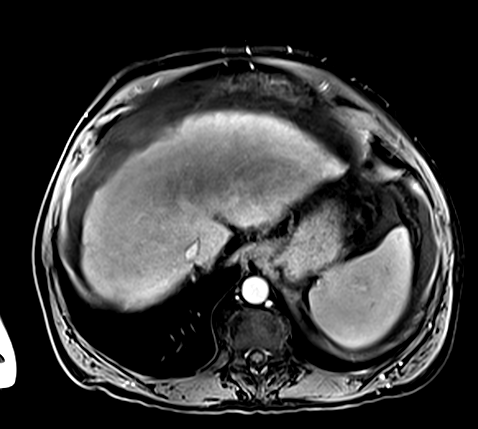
Liver MRI, transverse image.
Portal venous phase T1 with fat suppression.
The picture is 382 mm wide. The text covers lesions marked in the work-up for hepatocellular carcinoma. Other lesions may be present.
FINDINGS: There is a 15 mm lesion in segment VII. It is about isointense to the liver in the portal venous phase. It is cut away from its widest part here.
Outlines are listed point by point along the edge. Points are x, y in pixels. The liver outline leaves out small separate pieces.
Impression: Reading of the full exam: LI-RADS LR-5. Biopsy showed moderately differentiated hepatocellular carcinoma.
Liver outline: (232, 115) (262, 117) (270, 122) (288, 125) (304, 135) (342, 168) (335, 175) (322, 178) (298, 198) (284, 204) (273, 216) (269, 218) (254, 219) (252, 221) (234, 221) (229, 218) (221, 208) (219, 208) (214, 212) (211, 219) (226, 231) (226, 235) (214, 249) (211, 257) (205, 263) (197, 261) (197, 252) (202, 244) (202, 238) (199, 234) (196, 234) (181, 251) (181, 259) (191, 263) (190, 268) (176, 285) (157, 296) (142, 301) (122, 301) (111, 298) (100, 291) (92, 281) (86, 267) (86, 220) (99, 194) (122, 176) (123, 173) (125, 173) (127, 169) (142, 156) (159, 146) (175, 143) (179, 139) (184, 127) (193, 120) (204, 119) (207, 117) (230, 117).